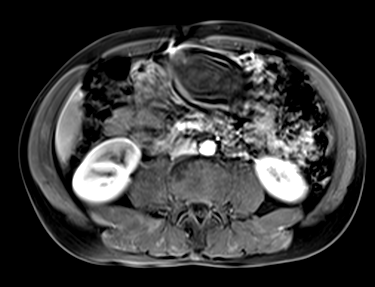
MRI abdomen, liver protocol, axial image.
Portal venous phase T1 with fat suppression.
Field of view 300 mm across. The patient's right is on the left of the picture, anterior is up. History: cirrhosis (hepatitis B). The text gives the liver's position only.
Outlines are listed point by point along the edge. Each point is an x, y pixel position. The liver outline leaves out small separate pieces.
The outline of the liver runs through 74,92 82,93 83,119 71,160 68,162 62,159 55,146 55,126 59,111.